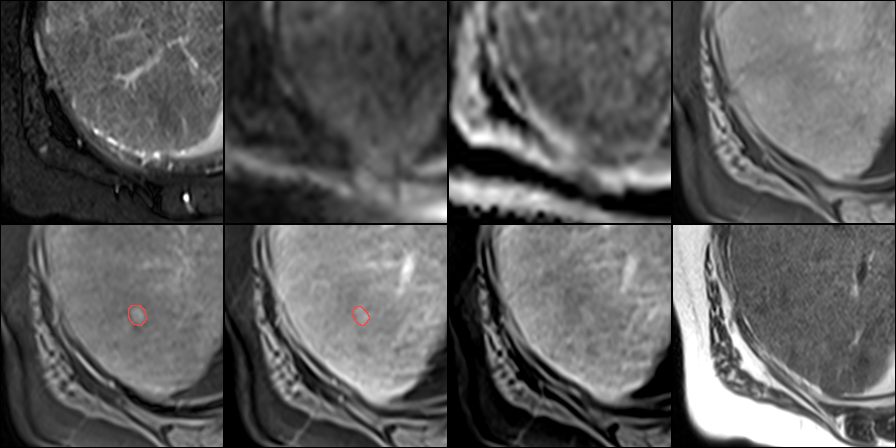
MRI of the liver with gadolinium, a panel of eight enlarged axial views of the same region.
Top row, left to right: fat-suppressed T2; high-b DWI; ADC map; pre-contrast T1. Bottom row: arterial phase; portal venous phase; delayed phase; T2 HASTE.
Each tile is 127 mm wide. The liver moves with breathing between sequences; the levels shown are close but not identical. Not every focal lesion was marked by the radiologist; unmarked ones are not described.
This image shows a 1.1 cm lesion in segment 7. It shows arterial phase hyperenhancement. It does not wash out in the portal venous phase and shows no capsule. It is not visible on T2, on high b-value diffusion, on the ADC map, on pre-contrast T1 or in the delayed phase. There is no restricted diffusion. It is small, is seen only after contrast and enhances in the arterial phase without washout, which fits nodule-like arterial phase hyperenhancement (NAPH).
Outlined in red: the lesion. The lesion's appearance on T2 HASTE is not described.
LR-3, intermediate probability of malignancy. The radiologist's working diagnosis was a dysplastic nodule.